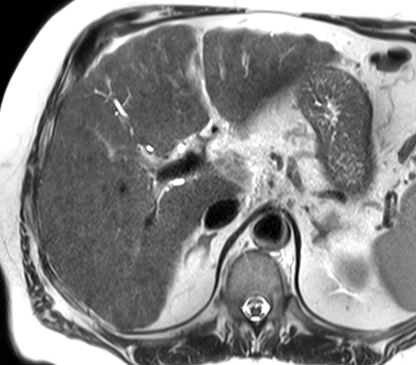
Hepatic MRI with an extracellular gadolinium agent, one level of the liver on nine sequences.
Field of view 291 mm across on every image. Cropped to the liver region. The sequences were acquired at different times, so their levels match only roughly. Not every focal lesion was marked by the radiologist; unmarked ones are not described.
(1/9) T2 HASTE.
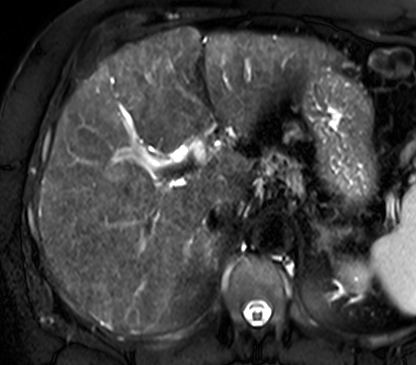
(2/9) T2 fat-sat. A 14 mm segment 5 lesion is mildly hyperintense on T2.
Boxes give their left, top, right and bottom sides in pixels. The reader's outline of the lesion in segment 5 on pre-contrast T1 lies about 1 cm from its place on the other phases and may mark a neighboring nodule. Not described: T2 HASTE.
Bounding box of the lesion in segment 5: left=108, top=166, right=126, bottom=180.
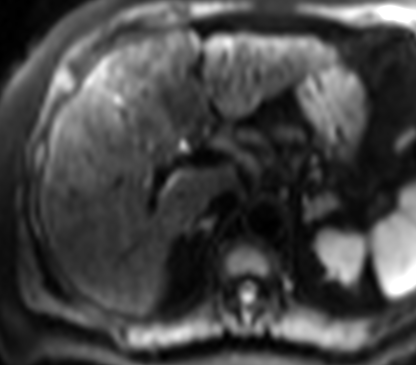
(3/9) DWI at low b-value (b = 50).
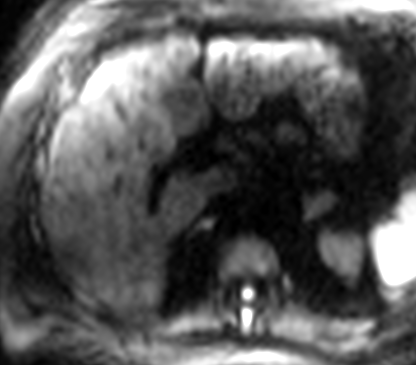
(4/9) Diffusion-weighted, high b-value (b = 800). The lesion in segment 5 has no correlate on high b-value diffusion.
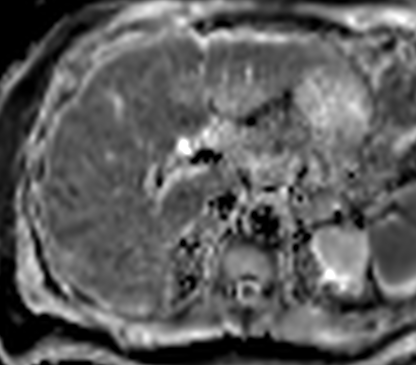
(5/9) Apparent diffusion coefficient map. The lesion in segment 5 cannot be told from the liver on the ADC map.
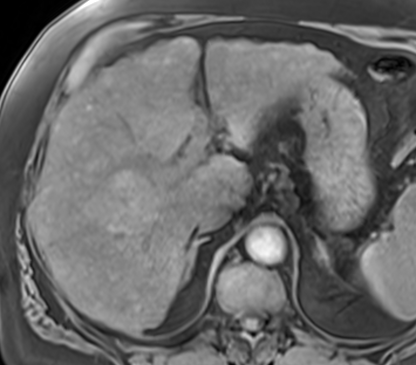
(6/9) Unenhanced T1 fat-sat. The lesion in segment 5 is brighter than the liver on pre-contrast T1. Position of the lesion in segment 5: left=116, top=174, right=126, bottom=185.
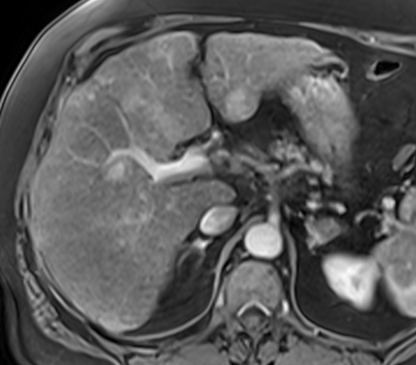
(7/9) Fat-suppressed T1, arterial phase. The lesion in segment 5 shows arterial phase hyperenhancement. Position of the lesion in segment 5: left=108, top=163, right=123, bottom=179.
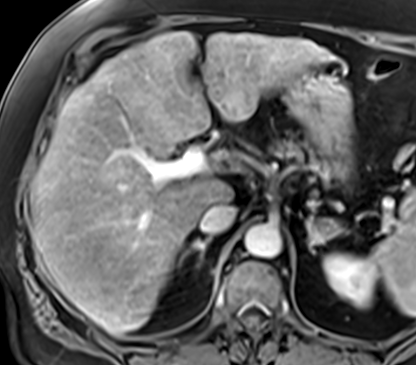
(8/9) T1 fat-sat after contrast, portal venous phase. The lesion in segment 5 has nearly the same signal as the liver in the portal venous phase. Position of the lesion in segment 5: left=109, top=163, right=123, bottom=178.
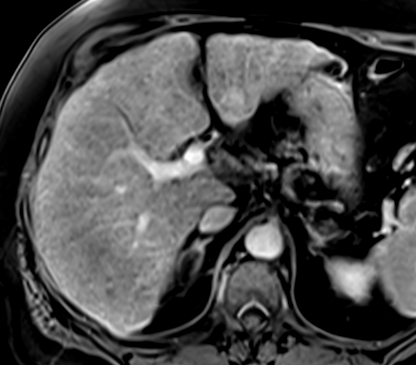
(9/9) Delayed phase T1 with fat suppression. The lesion in segment 5 is about isointense to the liver in the delayed phase. Bounding box of the lesion in segment 5: left=104, top=165, right=116, bottom=177.
Findings: The radiologist also recorded an enhancing capsule. Washout was recorded for this lesion and is subtle at most on these images. There is no restricted diffusion.
Impression: Lesion of 14 mm in segment 5. Major features: arterial phase hyperenhancement, washout and an enhancing capsule. LI-RADS category LR-5 (definitely HCC). HCC by imaging criteria. Another marked finding is a 25 mm segment 3 lesion (LR-5, HCC by imaging).